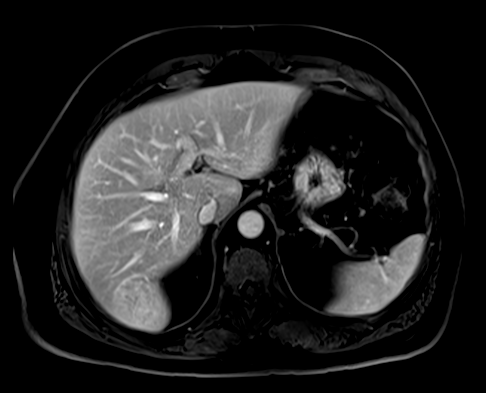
MRI abdomen, liver protocol, transverse image.
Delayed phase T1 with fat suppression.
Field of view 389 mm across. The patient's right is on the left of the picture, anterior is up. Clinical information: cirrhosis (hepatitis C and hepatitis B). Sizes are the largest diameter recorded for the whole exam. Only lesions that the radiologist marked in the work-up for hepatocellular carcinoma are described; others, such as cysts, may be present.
FINDINGS: This image shows an observation of 50 mm in segments 6 and 7. It remains hyperintense to the liver in the delayed phase without washout. The radiologist also recorded an enhancing capsule in the delayed phase.
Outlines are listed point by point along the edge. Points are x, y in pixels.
The outline of the observation runs through 128,280 141,282 144,287 153,294 154,312 151,320 145,324 132,325 124,322 112,307 112,293 117,288 117,286 125,283.